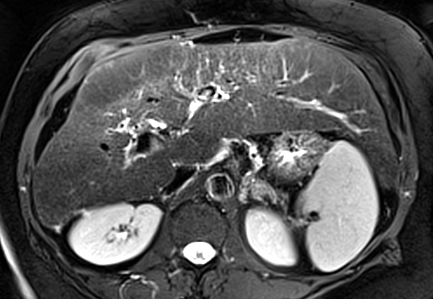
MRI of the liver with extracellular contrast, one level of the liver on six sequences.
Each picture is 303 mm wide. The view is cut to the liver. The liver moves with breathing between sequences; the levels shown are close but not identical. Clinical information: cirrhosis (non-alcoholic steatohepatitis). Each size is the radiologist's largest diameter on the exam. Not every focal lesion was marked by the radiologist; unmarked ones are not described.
Image 1 of 6: T2 fat-sat.
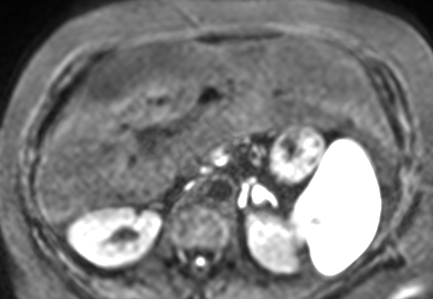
Image 2 of 6: DWI at high b-value, b800.
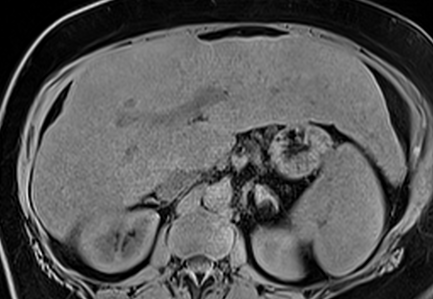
Image 3 of 6: Fat-suppressed T1 before contrast.
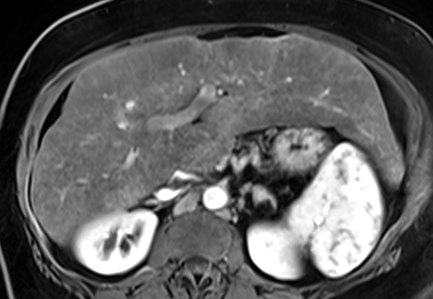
Image 4 of 6: Arterial phase T1 with fat suppression.
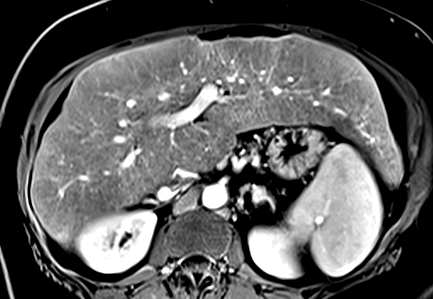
Image 5 of 6: Portal venous phase T1 with fat suppression.
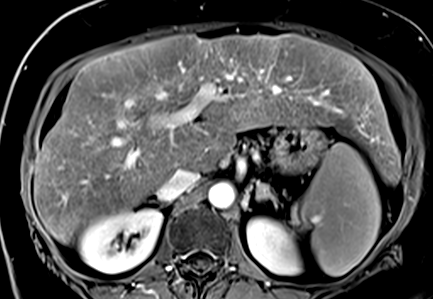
Image 6 of 6: T1 fat-sat after contrast, delayed phase.
Impression: No hepatocellular carcinoma was diagnosed in this patient.